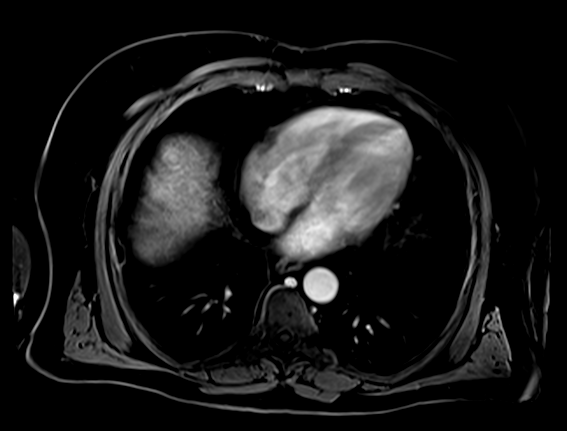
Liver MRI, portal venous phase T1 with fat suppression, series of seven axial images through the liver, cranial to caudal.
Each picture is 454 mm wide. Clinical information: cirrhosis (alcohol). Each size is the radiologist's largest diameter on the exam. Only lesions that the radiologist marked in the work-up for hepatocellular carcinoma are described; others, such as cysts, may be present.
Image 1 of 7
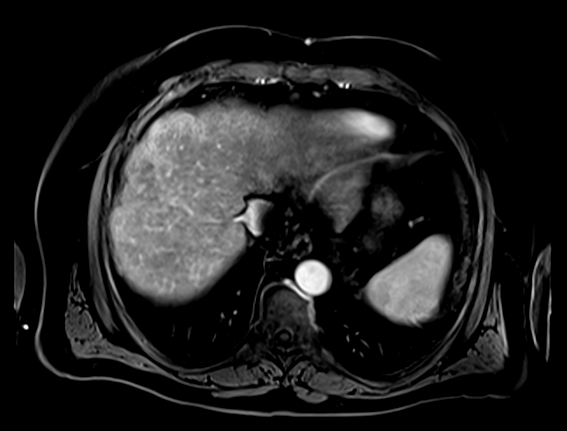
Image 2 of 7
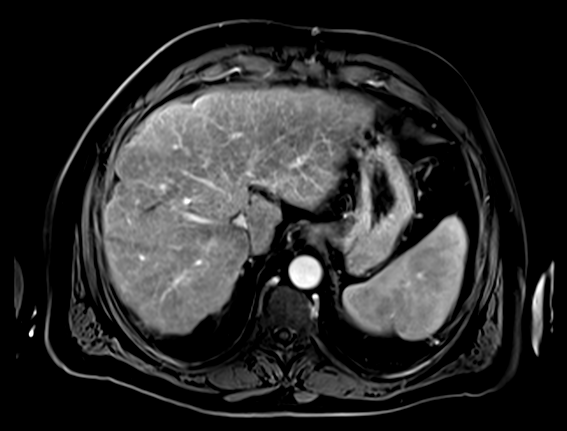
Image 3 of 7
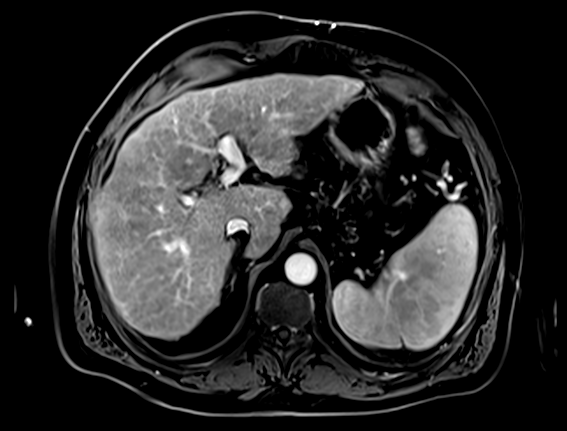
Image 4 of 7
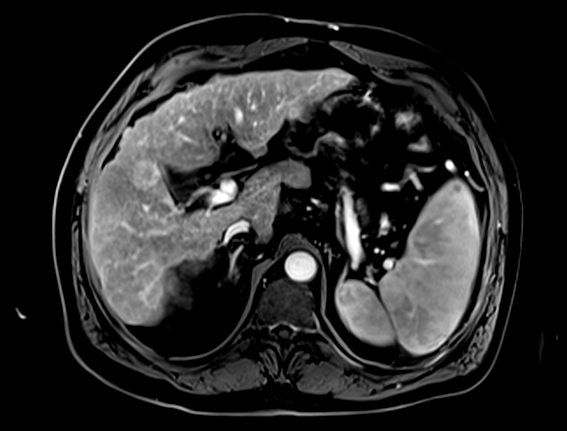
Image 5 of 7: A 4.8 cm mass in segment V is brighter than the liver in the portal venous phase.
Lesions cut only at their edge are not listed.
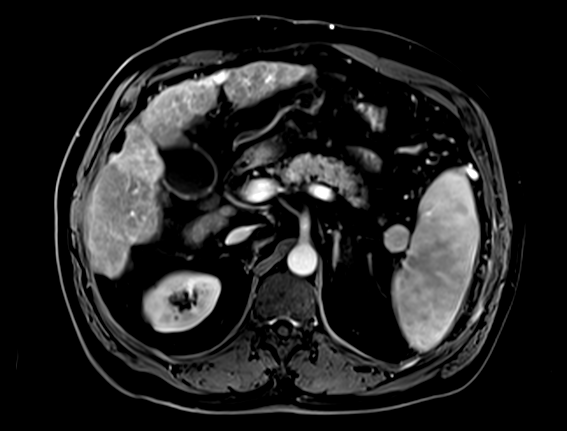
Image 6 of 7: The mass is seen again.
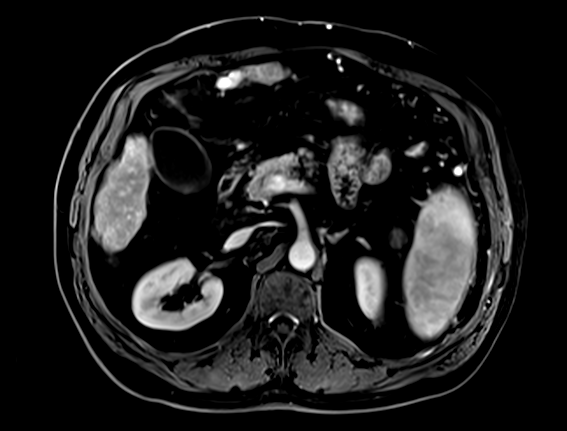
Image 7 of 7
Conclusion: Marked on the whole exam (one): 4.8 cm mass in segment V, LR-5, biopsy-proven HCC. Recorded pattern: single tumor; Barcelona criteria: early stage. The radiologist recorded extensive cirrhotic distortion, a nodular contour and varices as a sign of portal hypertension.